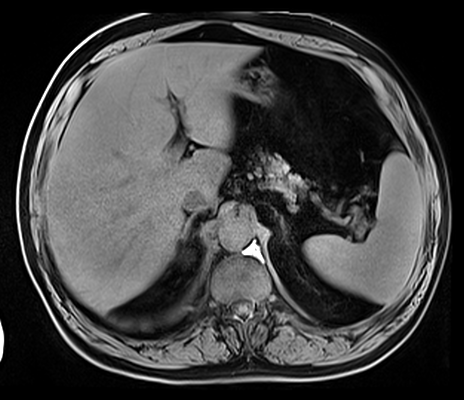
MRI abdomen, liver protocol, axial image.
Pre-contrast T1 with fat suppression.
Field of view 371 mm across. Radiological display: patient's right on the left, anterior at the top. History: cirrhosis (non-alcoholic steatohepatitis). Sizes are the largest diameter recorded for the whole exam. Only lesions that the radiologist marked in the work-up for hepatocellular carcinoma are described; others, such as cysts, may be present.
Conclusion: No hepatocellular carcinoma was diagnosed in this patient.